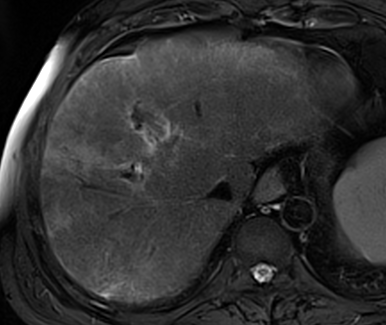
MRI abdomen, liver protocol with an extracellular gadolinium agent, six matched axial images.
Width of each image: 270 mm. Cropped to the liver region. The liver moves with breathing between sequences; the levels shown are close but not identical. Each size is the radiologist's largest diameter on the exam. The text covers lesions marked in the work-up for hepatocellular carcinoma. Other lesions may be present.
(1/6) Fat-suppressed T2.
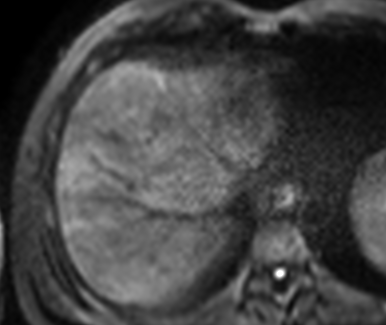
(2/6) DWI at high b-value, b800.
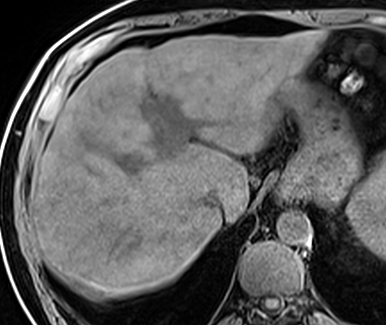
(3/6) Unenhanced T1 fat-sat.
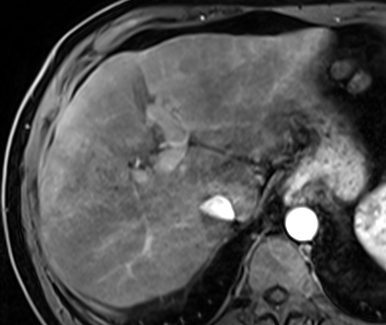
(4/6) Fat-suppressed T1, arterial phase.
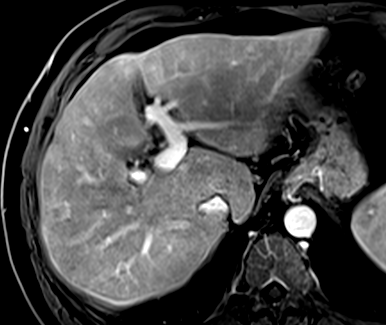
(5/6) Portal venous phase T1 with fat suppression.
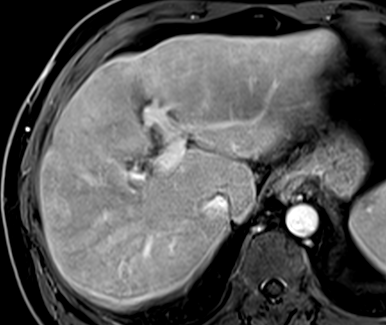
(6/6) T1 fat-sat after contrast, delayed phase.
This patient had no HCC. The liver is cirrhotic.